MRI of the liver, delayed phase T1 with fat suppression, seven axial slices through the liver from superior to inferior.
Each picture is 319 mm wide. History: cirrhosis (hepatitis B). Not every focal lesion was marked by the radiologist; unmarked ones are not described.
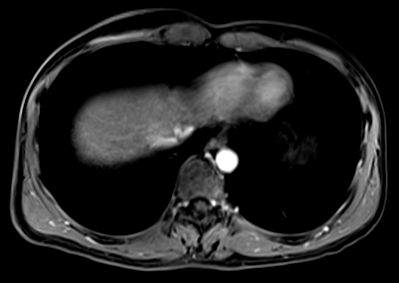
Image 1
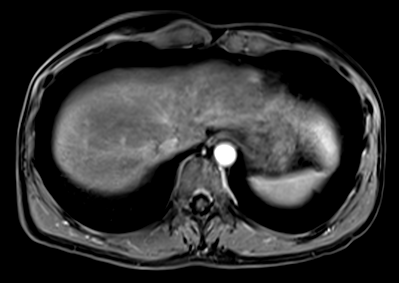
Image 2
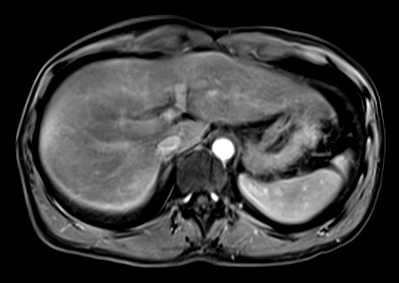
Image 3
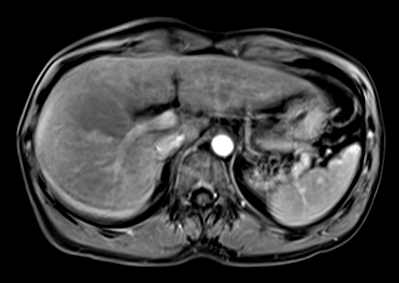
Image 4: A 1.8 cm segment III nodule is darker than the liver in the delayed phase (washout).
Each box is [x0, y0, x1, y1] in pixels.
Position of the nodule: [209, 90, 227, 109].
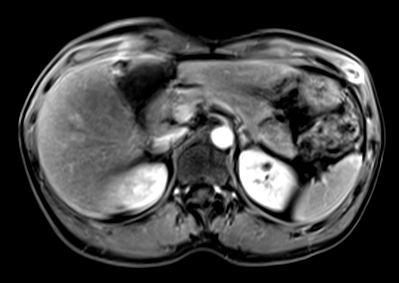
Image 5
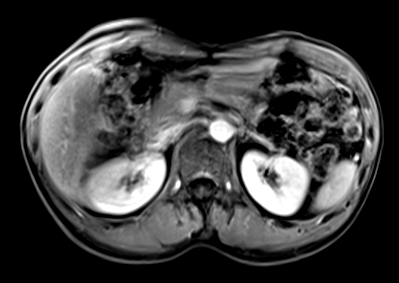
Image 6
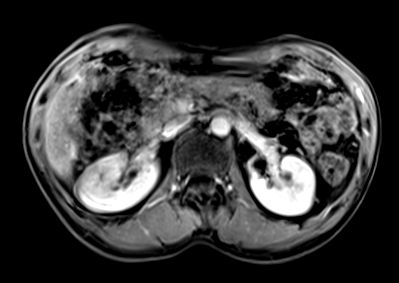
Image 7
One lesion marked on this exam: nodule of 1.8 cm in segment III, LR-5, biopsy-proven HCC. Single tumor, very early stage by the Barcelona criteria. The radiologist recorded mild cirrhotic distortion.